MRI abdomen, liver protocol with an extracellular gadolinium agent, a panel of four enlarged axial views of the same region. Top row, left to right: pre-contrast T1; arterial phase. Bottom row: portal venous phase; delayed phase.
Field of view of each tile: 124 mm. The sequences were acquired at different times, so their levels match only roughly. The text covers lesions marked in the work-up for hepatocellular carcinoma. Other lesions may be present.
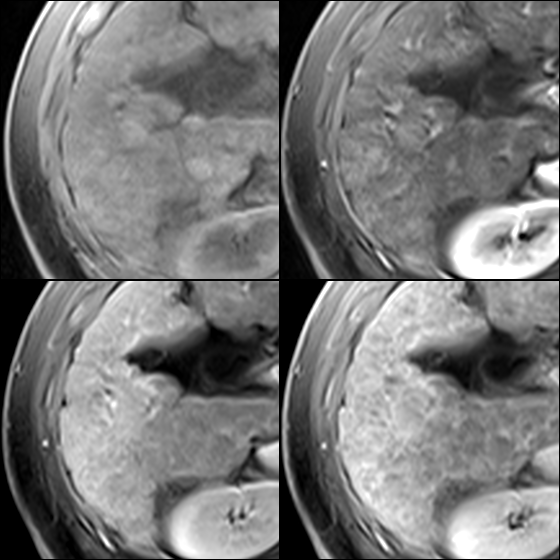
This image shows a 16 mm observation in segment V. It is mildly hyperintense on pre-contrast T1. It is hyperintense in the arterial phase. It cannot be told from the liver in the portal venous phase or in the delayed phase. Major LI-RADS features recorded: arterial phase hyperenhancement. LR-3, intermediate probability of malignancy. The radiologist's working diagnosis was a dysplastic nodule.